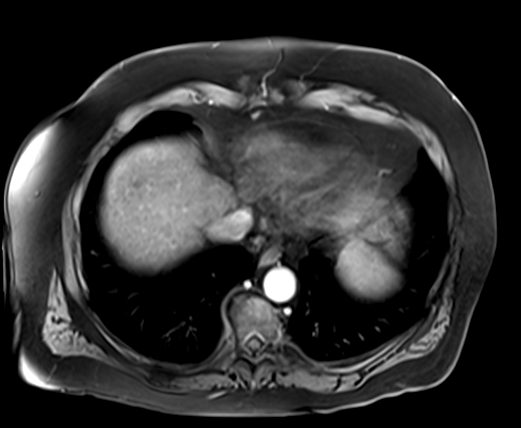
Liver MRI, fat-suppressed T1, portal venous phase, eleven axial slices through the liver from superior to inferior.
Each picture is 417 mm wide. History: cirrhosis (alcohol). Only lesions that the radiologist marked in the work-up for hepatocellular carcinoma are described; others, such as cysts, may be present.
Image 1
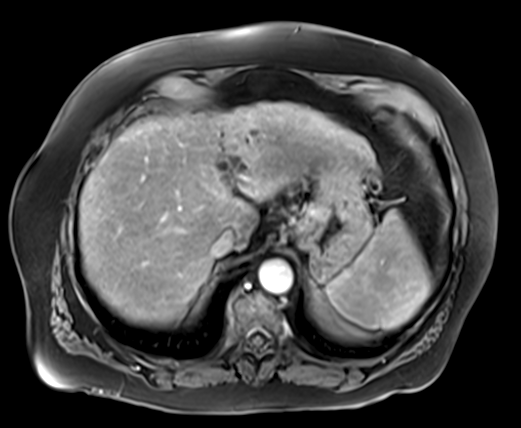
Image 2
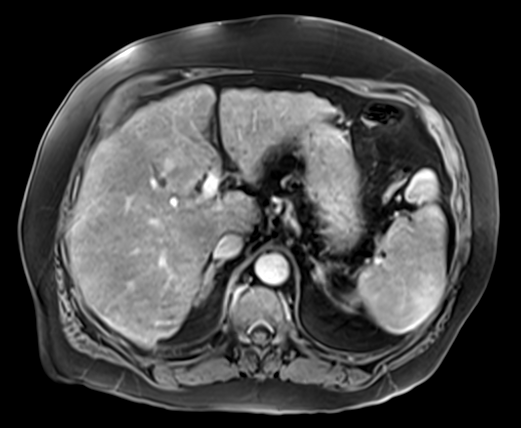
Image 3: A 1.1 cm observation in segment VII remains hyperintense to the liver in the portal venous phase without washout and shows no capsule. A 1.4 cm segment V observation is about isointense to the liver in the portal venous phase. A 1.5 cm observation in segment IV stays brighter than the liver in the portal venous phase (no washout) and shows no capsule.
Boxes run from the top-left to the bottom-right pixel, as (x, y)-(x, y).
Bounding box of the observation in segment VII: (127, 282)-(134, 291). Bounding box of the observation in segment V: (135, 197)-(146, 208). The observation in segment IV lies within (165, 159)-(175, 171).
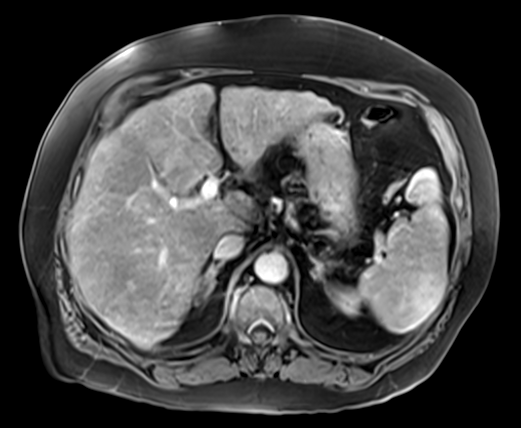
Image 4: The observation in segment VII is seen again. Bounding box of the observation in segment VII: (127, 281)-(134, 291). The observation in segment V is seen again. Position of the observation in segment V: (135, 197)-(147, 212). The observation in segment IV is seen again. Bounding box of the observation in segment IV: (165, 160)-(174, 170).
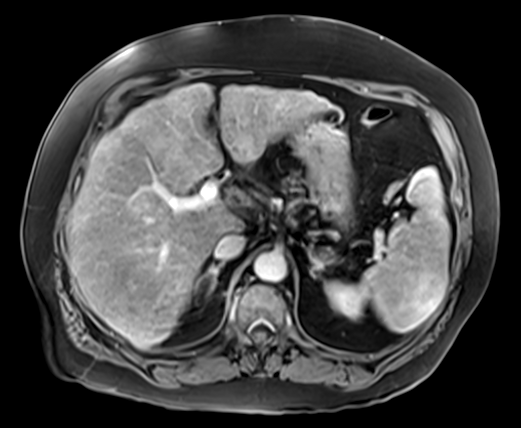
Image 5: The observation in segment VII is seen again. Position of the observation in segment VII: (127, 282)-(134, 291). The observation in segment V is seen again. Position of the observation in segment V: (135, 197)-(147, 212). An observation of 2.5 cm in segment III is brighter than the liver in the portal venous phase. Position of the observation in segment III: (233, 135)-(257, 160).
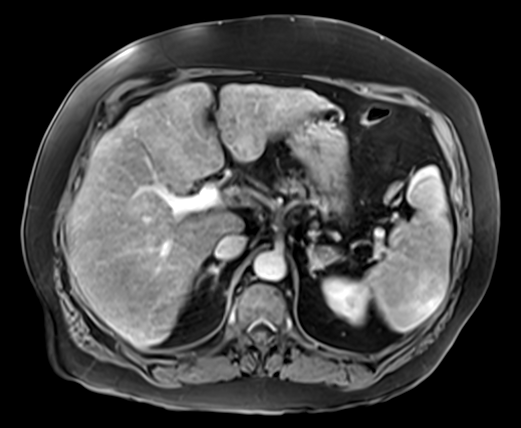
Image 6: The observation in segment V is seen again. Position of the observation in segment V: (135, 198)-(147, 211). The observation in segment III is seen again. Position of the observation in segment III: (233, 134)-(262, 159).
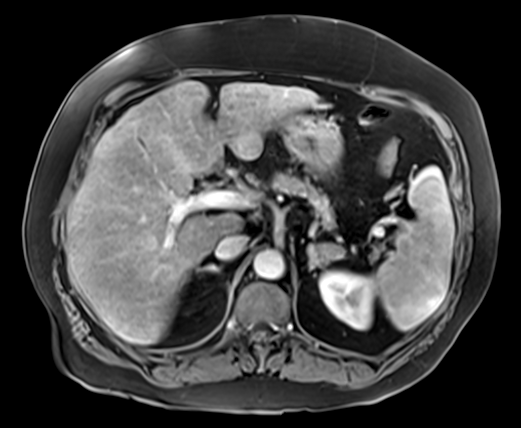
Image 7: A 1.7 cm observation in segment VI is brighter than the liver in the portal venous phase. Bounding box of the observation in segment VI: (142, 231)-(154, 249). The observation in segment III is seen again. Bounding box of the observation in segment III: (236, 133)-(261, 159).
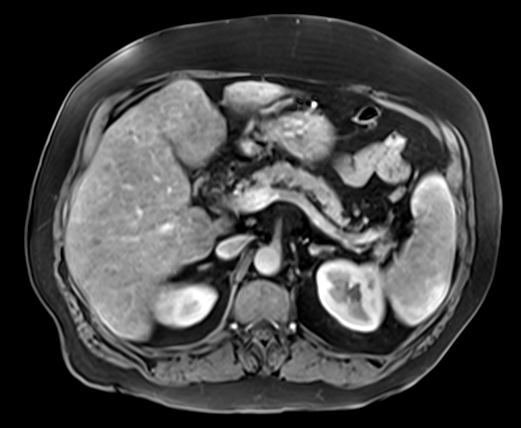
Image 8
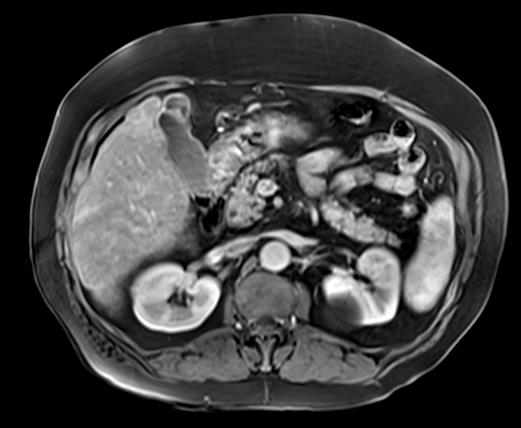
Image 9
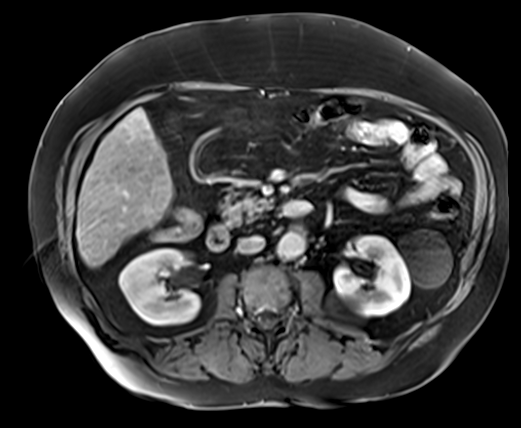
Image 10
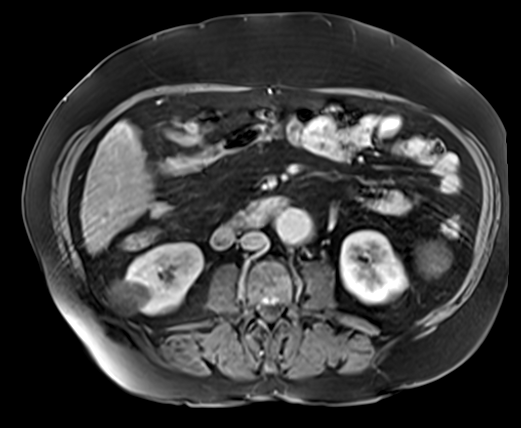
Image 11
Impression: Marked on the whole exam (five): 1.1 cm segment VII observation, LR-3, presumed dysplastic nodule; 2.5 cm observation in segment III, LR-5, HCC by imaging; observation of 1.5 cm in segment IV, LR-4, presumed dysplastic nodule; 1.4 cm observation in segment V, LR-5, HCC by imaging; 1.7 cm segment VI observation, LR-5, HCC by imaging. Multiple tumors, early stage by the Barcelona criteria. The radiologist recorded moderate cirrhotic distortion and varices as a sign of portal hypertension.